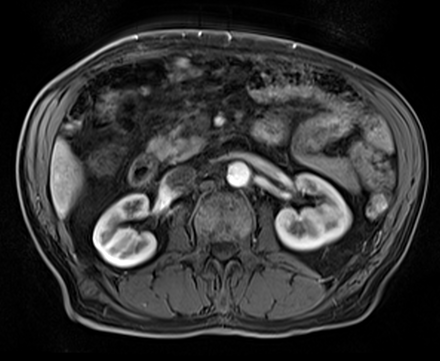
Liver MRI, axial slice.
Fat-suppressed T1, arterial phase.
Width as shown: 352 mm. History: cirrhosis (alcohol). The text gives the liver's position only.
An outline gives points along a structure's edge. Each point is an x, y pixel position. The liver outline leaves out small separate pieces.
The liver's border passes through 60,141 65,143 68,152 80,170 80,181 76,194 63,214 60,213 59,206 53,194 53,160 56,147.